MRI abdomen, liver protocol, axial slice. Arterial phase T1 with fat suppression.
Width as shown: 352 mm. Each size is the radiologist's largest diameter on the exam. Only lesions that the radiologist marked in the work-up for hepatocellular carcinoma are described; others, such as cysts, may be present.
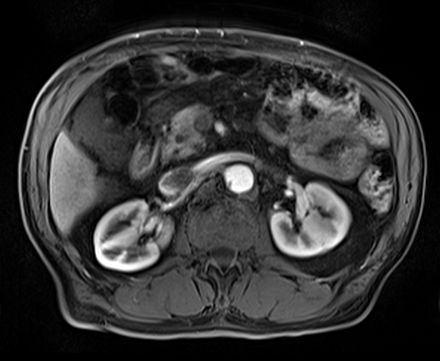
{"findings": "30 mm segment V observation. It has nearly the same signal as the liver in the arterial phase. This slice passes off its center. Arterial phase hyperenhancement was recorded for this lesion but is not obvious on this image.",
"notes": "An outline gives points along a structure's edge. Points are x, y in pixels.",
"position": "Outline of the observation: (85, 176) (90, 176) (94, 183) (95, 188) (92, 202) (89, 202) (81, 197) (81, 182).", "impression": "With all sequences, the radiologist's category is LI-RADS LR-5. Diagnosed as hepatocellular carcinoma on imaging."}